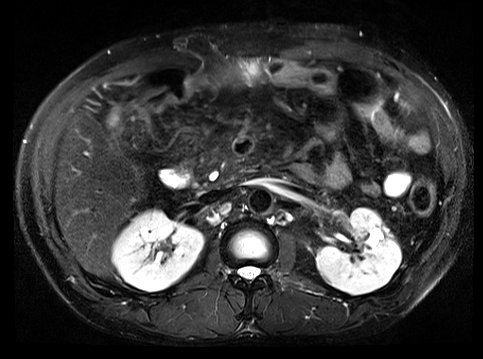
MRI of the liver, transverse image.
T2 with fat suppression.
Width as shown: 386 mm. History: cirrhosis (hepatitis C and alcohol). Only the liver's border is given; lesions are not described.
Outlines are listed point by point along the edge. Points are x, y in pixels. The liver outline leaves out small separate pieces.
The liver's border passes through 77,115 87,117 95,123 110,144 125,159 135,178 135,193 131,207 115,228 108,243 108,275 91,269 77,255 66,234 61,211 58,207 58,174 61,168 61,160 68,130.